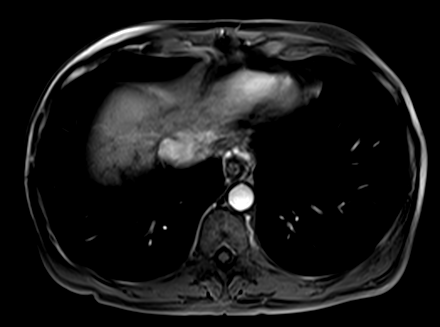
MRI abdomen, liver protocol, T1 fat-sat after contrast, portal venous phase, seven axial slices through the liver from superior to inferior.
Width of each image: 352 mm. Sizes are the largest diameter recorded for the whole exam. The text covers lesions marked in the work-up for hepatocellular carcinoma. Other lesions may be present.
(1/7)
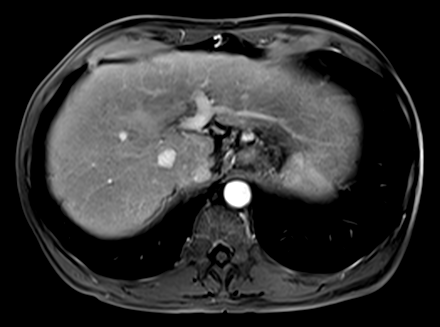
(2/7) A 1.7 cm segment I observation stays brighter than the liver in the portal venous phase (no washout).
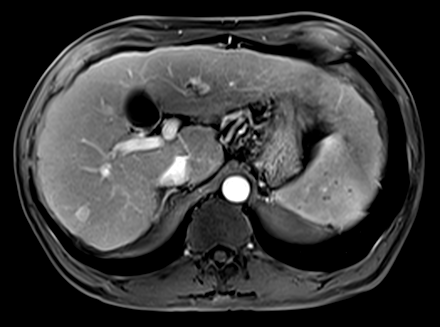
(3/7) An observation of 1.5 cm in segment VII remains hyperintense to the liver in the portal venous phase without washout.
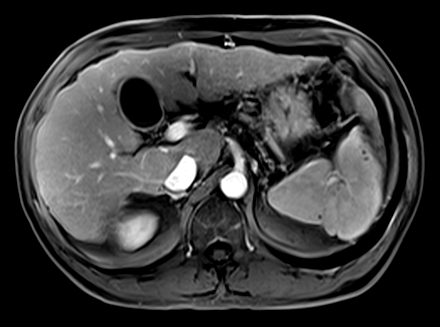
(4/7)
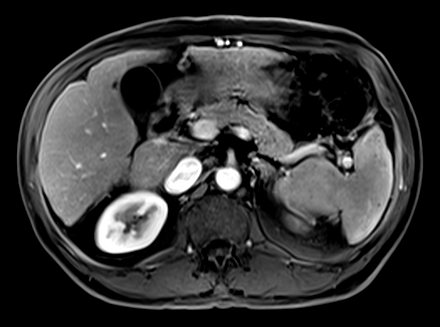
(5/7)
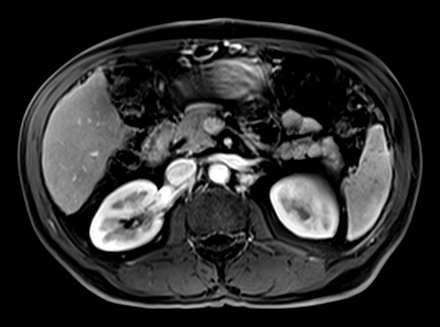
(6/7)
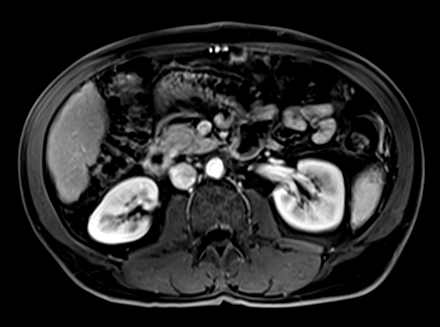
(7/7)
Two lesions marked on this exam: 1.5 cm segment VII observation, LR-5, HCC by imaging; observation of 1.7 cm in segment I, LR-5, HCC by imaging. Recorded pattern: multiple tumors; Barcelona criteria: early stage. The liver is cirrhotic. The radiologist recorded moderate cirrhotic distortion, a nodular contour and varices as a sign of portal hypertension.